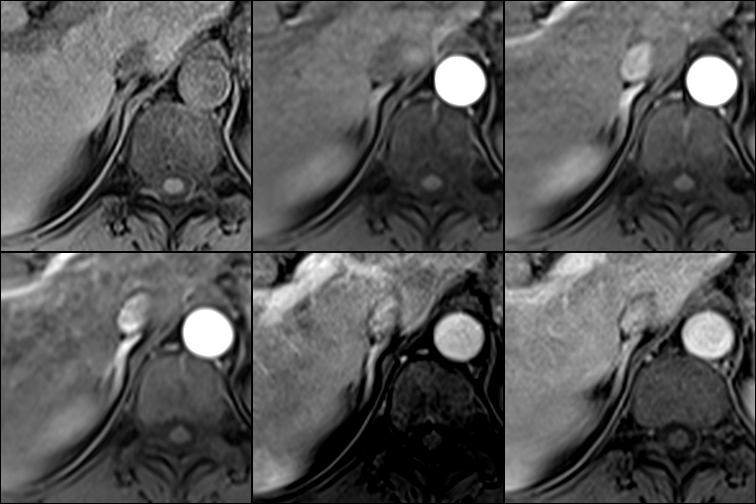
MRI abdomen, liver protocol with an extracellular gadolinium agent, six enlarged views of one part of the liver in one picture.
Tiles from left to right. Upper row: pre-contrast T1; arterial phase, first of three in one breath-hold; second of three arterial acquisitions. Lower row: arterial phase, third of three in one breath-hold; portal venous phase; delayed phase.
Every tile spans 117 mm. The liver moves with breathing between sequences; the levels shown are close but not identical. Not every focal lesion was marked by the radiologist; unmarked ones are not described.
Conclusion: No HCC was found on this exam. Known cirrhosis.